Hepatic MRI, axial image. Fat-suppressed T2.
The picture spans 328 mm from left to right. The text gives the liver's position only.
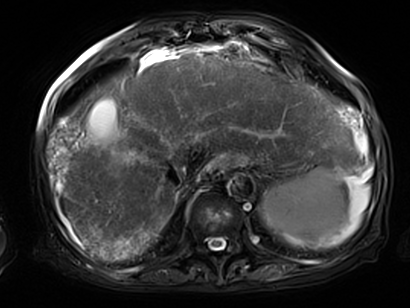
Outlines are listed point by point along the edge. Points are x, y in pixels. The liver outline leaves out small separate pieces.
Liver outline: (184, 55) (208, 55) (211, 57) (224, 57) (240, 61) (248, 61) (275, 78) (295, 87) (317, 102) (323, 104) (338, 118) (347, 133) (352, 145) (348, 162) (329, 161) (327, 159) (309, 158) (307, 156) (271, 158) (247, 146) (230, 148) (208, 147) (193, 156) (184, 158) (180, 169) (172, 163) (167, 167) (166, 173) (172, 188) (172, 194) (153, 228) (144, 237) (132, 244) (119, 248) (93, 244) (78, 232) (66, 211) (66, 182) (68, 180) (69, 168) (88, 140) (104, 139) (115, 133) (124, 112) (121, 107) (122, 98) (126, 91) (143, 73) (158, 64) (163, 64) (173, 58).